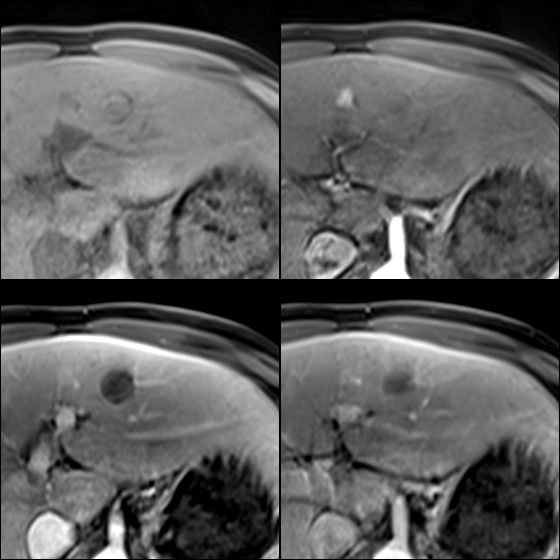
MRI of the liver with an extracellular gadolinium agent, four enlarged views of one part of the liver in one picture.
Top row, left to right: pre-contrast T1; arterial phase. Bottom row: portal venous phase; delayed phase.
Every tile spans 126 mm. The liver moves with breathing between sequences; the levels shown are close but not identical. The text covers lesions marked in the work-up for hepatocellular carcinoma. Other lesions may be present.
Description: This image shows an 18 mm segment II nodule. It has nearly the same signal as the liver on pre-contrast T1. It is about isointense to the liver in the arterial phase. It shows washout in the portal venous phase. It shows washout in the delayed phase. An enhancing capsule was recorded for this lesion. Arterial phase hyperenhancement was recorded for this lesion but is not obvious on these views.
Impression: 18 mm nodule in segment II. Also recorded: blood products in the lesion and necrosis. LI-RADS LR-5. HCC by imaging criteria. Also in view: a 12 mm segment II nodule (LR-5, HCC by imaging).